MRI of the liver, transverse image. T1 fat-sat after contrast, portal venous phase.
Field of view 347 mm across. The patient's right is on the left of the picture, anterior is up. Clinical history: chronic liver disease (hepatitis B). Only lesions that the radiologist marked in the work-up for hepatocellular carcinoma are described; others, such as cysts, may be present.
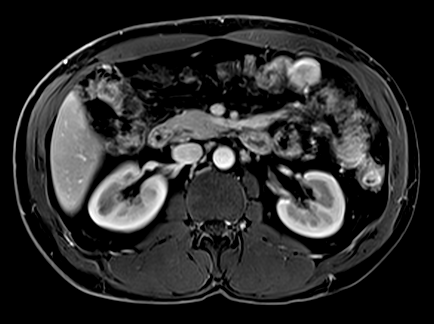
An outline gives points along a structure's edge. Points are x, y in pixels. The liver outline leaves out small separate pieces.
Liver outline: 72,92 76,95 79,101 86,126 98,151 98,157 88,186 79,204 70,211 62,205 56,193 53,175 51,172 51,141 57,118.